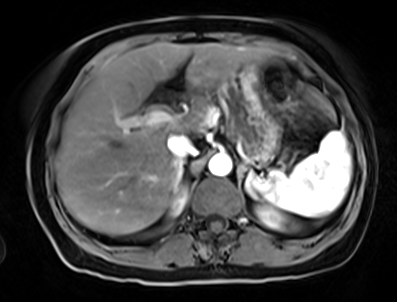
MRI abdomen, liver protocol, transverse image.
Arterial phase T1 with fat suppression.
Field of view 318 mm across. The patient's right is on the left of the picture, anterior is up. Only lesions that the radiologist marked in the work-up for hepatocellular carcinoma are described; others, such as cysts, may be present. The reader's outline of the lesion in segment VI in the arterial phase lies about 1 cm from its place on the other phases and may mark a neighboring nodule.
There is a lesion in segment VI. It has nearly the same signal as the liver in the arterial phase.